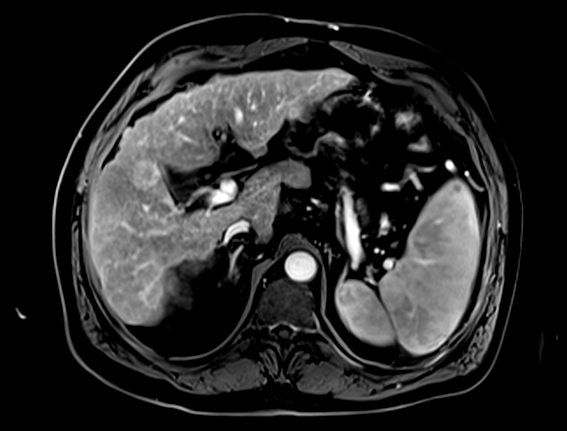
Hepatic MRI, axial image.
Fat-suppressed T1, portal venous phase.
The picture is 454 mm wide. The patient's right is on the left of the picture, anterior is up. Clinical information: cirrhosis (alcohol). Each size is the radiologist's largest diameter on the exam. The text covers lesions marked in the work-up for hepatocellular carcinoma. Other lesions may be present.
{"findings": "Lesion of 48 mm in segment 5. It is brighter than the liver in the portal venous phase. It is cut away from its widest part here. The radiologist also recorded an enhancing capsule in the portal venous phase. Washout in the portal venous phase was recorded for this lesion but is not obvious on this image.", "impression": "On the whole exam it was read as LI-RADS LR-5. Tissue diagnosis: well differentiated HCC."}